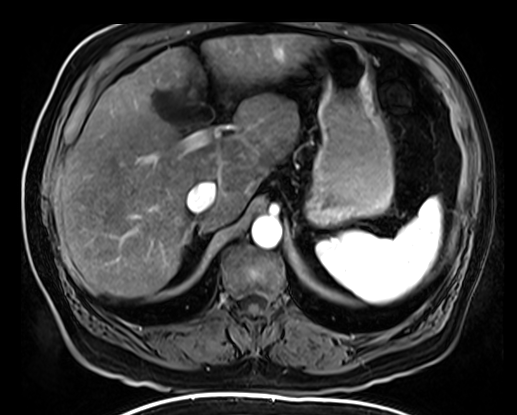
MRI of the liver, axial image.
Arterial phase T1 with fat suppression.
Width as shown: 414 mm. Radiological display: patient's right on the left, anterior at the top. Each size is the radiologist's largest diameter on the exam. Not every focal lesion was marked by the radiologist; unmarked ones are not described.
Reading: There is a 1.2 cm nodule in segment III. It is hyperenhancing in the arterial phase.
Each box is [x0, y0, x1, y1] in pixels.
Bounding box of the nodule: [274, 48, 283, 61].
IMPRESSION: With all sequences, the radiologist's category is LI-RADS LR-5. Diagnosed as hepatocellular carcinoma on imaging.